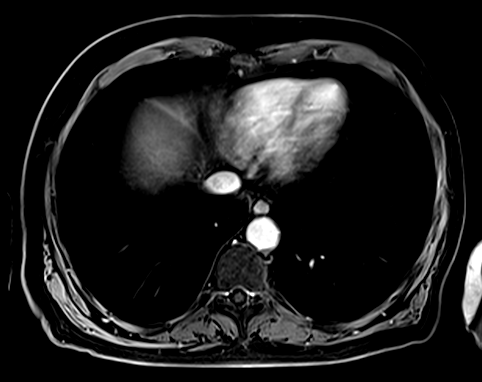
Liver MRI, axial image.
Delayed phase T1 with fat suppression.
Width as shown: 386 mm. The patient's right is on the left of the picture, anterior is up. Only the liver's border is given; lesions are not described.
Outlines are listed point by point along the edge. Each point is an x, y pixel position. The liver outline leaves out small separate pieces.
The outline of the liver runs through 192,97 196,97 204,104 209,117 210,131 207,135 206,155 204,157 202,170 198,176 187,185 175,187 163,193 146,195 132,185 129,178 129,130 133,118 138,111 146,105 157,102 175,103.